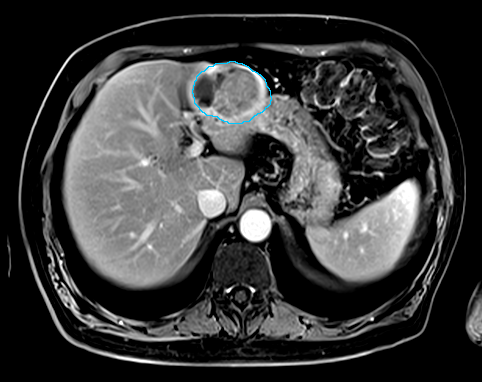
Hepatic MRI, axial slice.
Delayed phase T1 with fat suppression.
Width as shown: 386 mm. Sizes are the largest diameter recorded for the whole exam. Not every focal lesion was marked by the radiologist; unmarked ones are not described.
Findings: This image shows a 62 mm observation in segments II and III. It is darker than the liver in the delayed phase (washout) and has an enhancing capsule.
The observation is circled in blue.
Summary: On the whole exam it was read as LR-5 (definitely HCC). Diagnosed as hepatocellular carcinoma on imaging.